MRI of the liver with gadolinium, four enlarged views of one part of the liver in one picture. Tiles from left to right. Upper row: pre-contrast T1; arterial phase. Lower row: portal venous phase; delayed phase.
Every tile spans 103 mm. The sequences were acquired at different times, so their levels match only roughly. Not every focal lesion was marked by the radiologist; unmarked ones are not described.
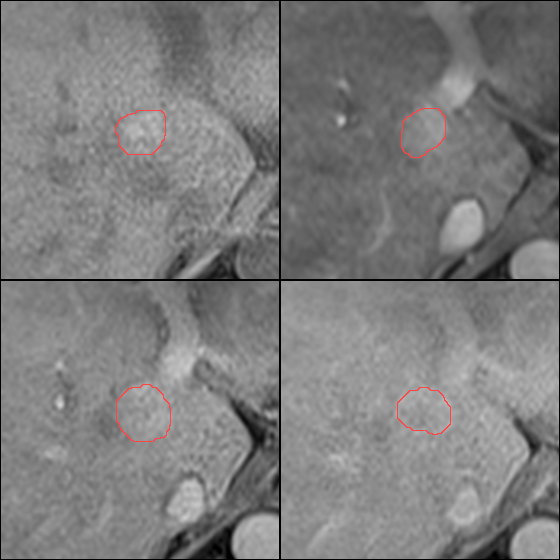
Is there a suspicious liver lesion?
A 2.4 cm segment 8 nodule is seen. It is hyperintense on pre-contrast T1. It is brighter than the liver in the arterial phase. It has nearly the same signal as the liver in the portal venous phase. It has nearly the same signal as the liver in the delayed phase and is bordered by an enhancing capsule. Washout was recorded for this lesion and is subtle at most on these views.
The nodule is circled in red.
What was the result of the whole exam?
2.4 cm segment 8 nodule. LI-RADS LR-5. Tissue diagnosis: HCC.